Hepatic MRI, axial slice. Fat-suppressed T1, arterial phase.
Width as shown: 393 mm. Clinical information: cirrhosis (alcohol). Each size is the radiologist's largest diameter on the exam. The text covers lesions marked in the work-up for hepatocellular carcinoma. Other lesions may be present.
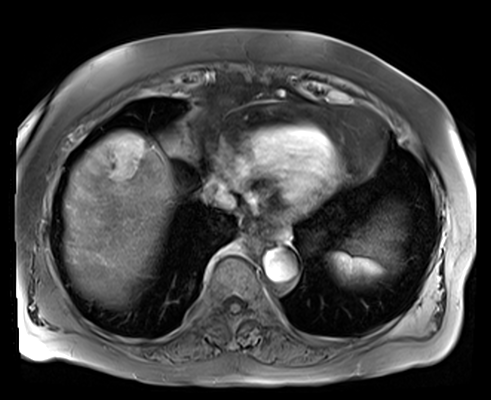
Reading: A 57 mm segment 8 observation is seen. It is hyperenhancing in the arterial phase.
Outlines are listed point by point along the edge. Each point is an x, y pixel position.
The outline of the observation runs through 123,133 138,136 144,142 144,153 134,175 119,181 91,174 87,168 87,159 90,153 105,141.